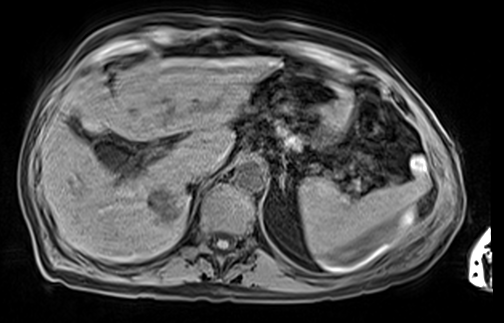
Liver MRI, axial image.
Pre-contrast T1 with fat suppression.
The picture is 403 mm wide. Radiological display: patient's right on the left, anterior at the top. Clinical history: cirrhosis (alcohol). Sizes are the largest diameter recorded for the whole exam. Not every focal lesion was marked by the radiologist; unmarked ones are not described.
Reading: There is a mass of 3.5 cm in segment VII. It is hypointense on pre-contrast T1.
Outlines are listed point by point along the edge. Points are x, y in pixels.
The outline of the mass runs through 155,191 177,191 184,198 184,214 182,219 177,224 154,225 150,224 145,219 146,201 150,194.
IMPRESSION: Reading of the full exam: LR-5, definitely HCC. Biopsy showed well differentiated hepatocellular carcinoma.